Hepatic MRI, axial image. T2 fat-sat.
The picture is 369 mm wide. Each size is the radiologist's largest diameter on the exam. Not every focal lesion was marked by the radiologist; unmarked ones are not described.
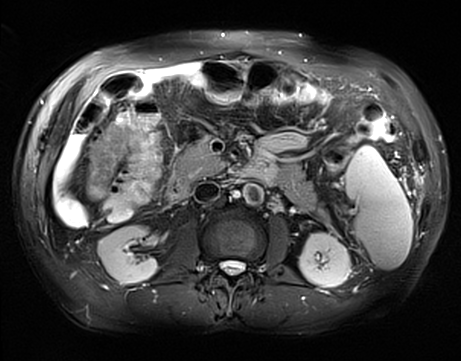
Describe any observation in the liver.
There is a 23 mm observation in segment 6. It is mildly hyperintense on T2.
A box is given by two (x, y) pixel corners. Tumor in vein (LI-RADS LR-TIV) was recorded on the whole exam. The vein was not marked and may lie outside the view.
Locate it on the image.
Position of the observation: (88, 185)-(107, 201).
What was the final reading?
Recorded as hepatocellular carcinoma.